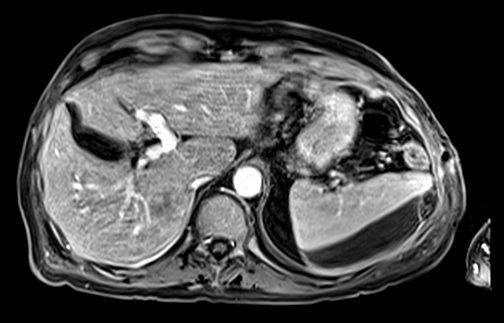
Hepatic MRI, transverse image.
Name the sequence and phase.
Portal venous phase T1 with fat suppression.
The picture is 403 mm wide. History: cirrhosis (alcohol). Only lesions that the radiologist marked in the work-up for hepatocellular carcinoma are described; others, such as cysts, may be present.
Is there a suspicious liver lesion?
There is a 35 mm segment VII observation. It is darker than the liver in the portal venous phase (washout). An enhancing capsule in the portal venous phase was recorded for this lesion.
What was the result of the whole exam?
On the whole exam it was read as LI-RADS LR-5. Biopsy showed well differentiated hepatocellular carcinoma.